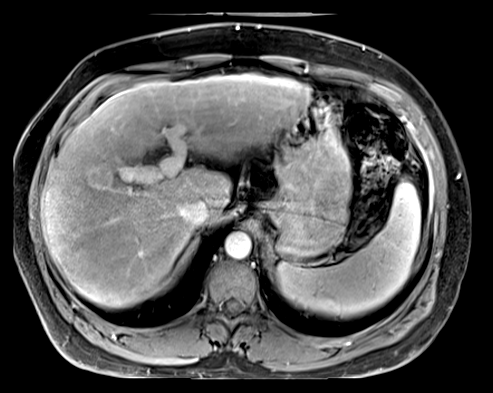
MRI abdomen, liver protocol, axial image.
Fat-suppressed T1, portal venous phase.
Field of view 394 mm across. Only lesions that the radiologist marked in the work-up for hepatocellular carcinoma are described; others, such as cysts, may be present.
FINDINGS: Observation in segment VIII. It has nearly the same signal as the liver in the portal venous phase. An enhancing capsule in the portal venous phase was recorded for this lesion. Washout in the portal venous phase was recorded for this lesion and is subtle at most on this image.
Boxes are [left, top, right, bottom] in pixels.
The observation lies within [81, 167, 111, 191].
IMPRESSION: With all sequences, the radiologist's category is LI-RADS LR-5. Diagnosed as hepatocellular carcinoma on imaging.